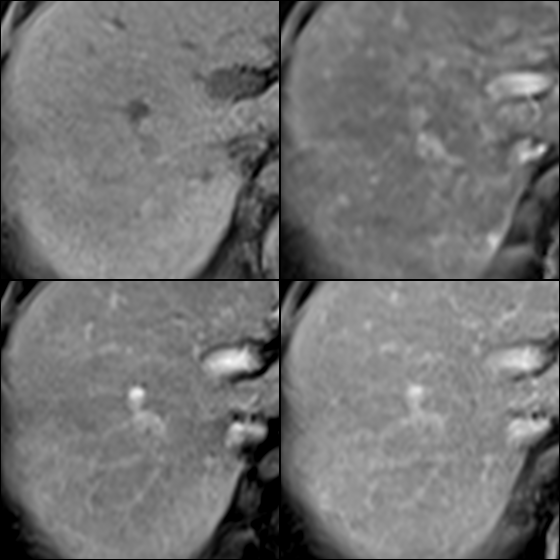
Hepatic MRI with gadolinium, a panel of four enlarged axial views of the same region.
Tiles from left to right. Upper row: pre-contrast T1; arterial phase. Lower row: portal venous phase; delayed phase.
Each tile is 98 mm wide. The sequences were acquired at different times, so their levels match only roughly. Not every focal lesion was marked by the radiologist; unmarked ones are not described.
FINDINGS: There is a lesion of 1.6 cm in segment VIII. It has low signal on pre-contrast T1. It is hyperenhancing in the arterial phase. It stays brighter than the liver in the portal venous phase (no washout). It does not wash out in the delayed phase and has an enhancing capsule. These views pass off its widest part.
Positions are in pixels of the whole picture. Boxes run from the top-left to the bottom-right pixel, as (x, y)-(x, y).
Position of the lesion on the portal venous phase tile: (136, 414)-(162, 436).
Conclusion: 1.6 cm segment VIII lesion. Major LI-RADS features recorded: arterial phase hyperenhancement and an enhancing capsule. Recorded as hepatocellular carcinoma.